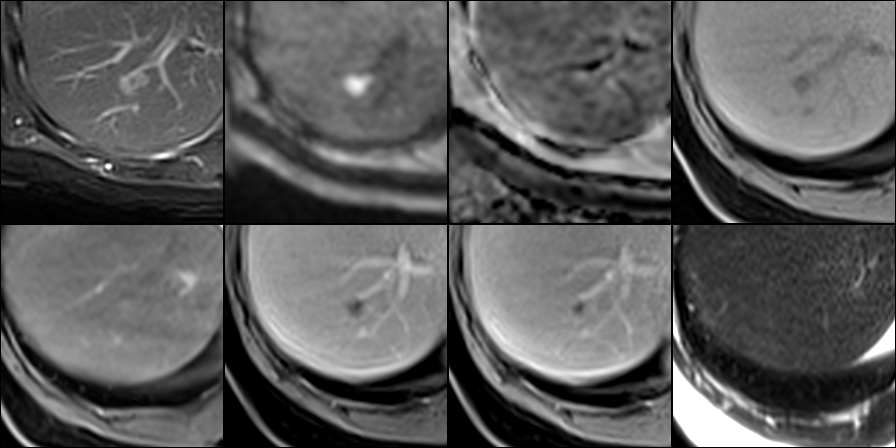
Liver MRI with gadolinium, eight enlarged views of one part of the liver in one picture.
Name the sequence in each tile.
Top row, left to right: fat-suppressed T2; high-b DWI; ADC map; pre-contrast T1. Bottom row: arterial phase; portal venous phase; delayed phase; T2 HASTE.
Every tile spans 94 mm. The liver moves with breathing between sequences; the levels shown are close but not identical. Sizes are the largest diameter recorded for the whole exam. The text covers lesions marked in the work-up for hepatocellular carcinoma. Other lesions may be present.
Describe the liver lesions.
This image shows a 1.4 cm segment VI nodule. It is brighter than the liver on T2. It is hyperintense on high b-value diffusion. It can be seen on the ADC map. It has low signal on pre-contrast T1. It is about isointense to the liver in the arterial phase. It shows washout in the portal venous phase. It is darker than the liver in the delayed phase (washout).
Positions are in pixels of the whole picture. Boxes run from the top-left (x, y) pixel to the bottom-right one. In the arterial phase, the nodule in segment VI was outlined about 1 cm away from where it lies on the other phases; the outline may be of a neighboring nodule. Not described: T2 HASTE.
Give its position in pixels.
Position of the nodule on the delayed phase tile: (571, 301) to (586, 319).
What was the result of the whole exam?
1.4 cm segment VI nodule. LR-M (probably or definitely malignant, not specific for HCC). Biopsy: moderately differentiated hepatocellular carcinoma.